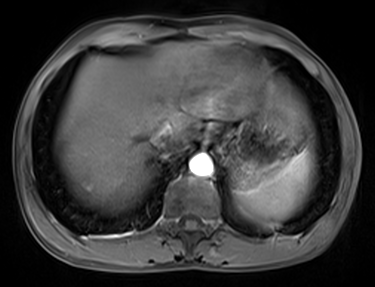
MRI of the liver, transverse image.
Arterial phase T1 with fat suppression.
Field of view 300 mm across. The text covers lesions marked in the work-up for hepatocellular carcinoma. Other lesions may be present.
- Findings: There is a 10 mm segment 7 lesion. It is hyperintense in the arterial phase. This slice passes off its center.
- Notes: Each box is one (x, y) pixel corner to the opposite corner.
- Position: The lesion lies within (86, 185) to (91, 190).
- Impression: With all sequences, the radiologist's category is LR-5 (definitely HCC). HCC by imaging criteria.